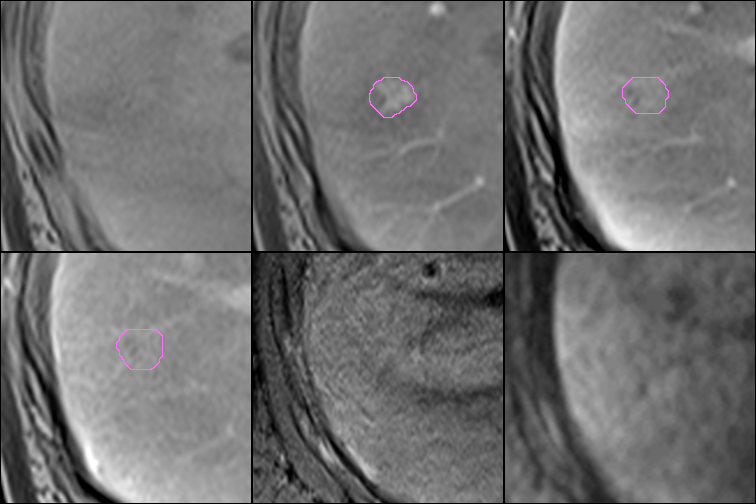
Liver MRI with extracellular contrast, a panel of six enlarged axial views of the same region.
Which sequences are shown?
Tiles from left to right. Upper row: pre-contrast T1; arterial phase; portal venous phase. Lower row: delayed phase; fat-suppressed T2; high-b DWI.
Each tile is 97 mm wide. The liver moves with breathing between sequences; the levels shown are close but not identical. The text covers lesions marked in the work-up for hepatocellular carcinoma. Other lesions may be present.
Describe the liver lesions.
An 18 mm segment VII lesion is seen. It is hyperenhancing in the arterial phase. It is about isointense to the liver in the portal venous phase. It shows subtle washout in the delayed phase. It has no correlate on pre-contrast T1, on T2 or on high b-value diffusion. An enhancing capsule was recorded for this lesion.
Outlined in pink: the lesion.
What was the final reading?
18 mm segment VII lesion. LI-RADS category LR-5 (definitely HCC). HCC by imaging criteria.